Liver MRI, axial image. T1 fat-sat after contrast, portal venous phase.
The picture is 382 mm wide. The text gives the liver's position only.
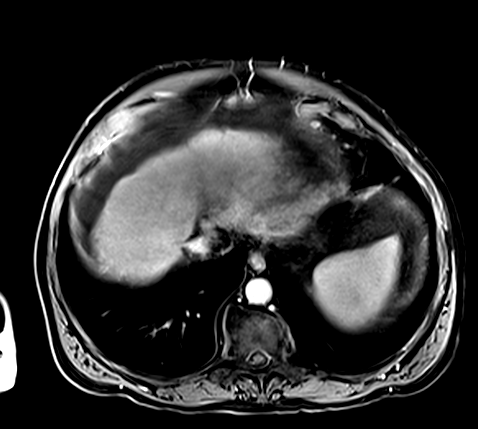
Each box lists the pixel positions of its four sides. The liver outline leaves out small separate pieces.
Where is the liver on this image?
The liver lies within left=95, top=135, right=342, bottom=278.